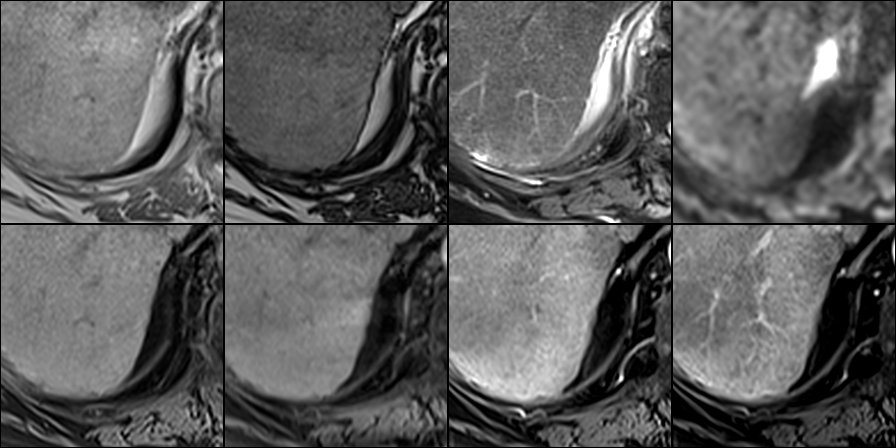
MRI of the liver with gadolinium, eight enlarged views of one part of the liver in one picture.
Tiles from left to right. Upper row: in-phase T1; opposed-phase T1; fat-suppressed T2; high-b DWI. Lower row: pre-contrast T1; arterial phase; portal venous phase; delayed phase.
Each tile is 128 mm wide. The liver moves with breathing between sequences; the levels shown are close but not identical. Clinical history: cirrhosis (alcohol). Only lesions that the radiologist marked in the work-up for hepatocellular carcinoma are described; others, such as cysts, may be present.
No HCC was found on this exam.